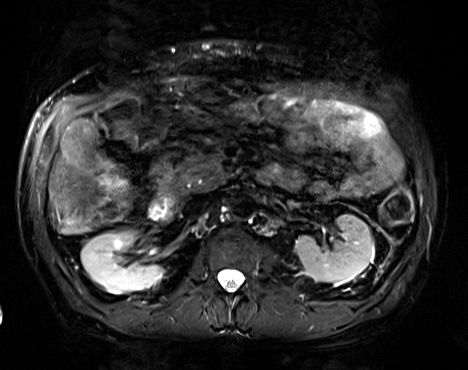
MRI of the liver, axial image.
T2 with fat suppression.
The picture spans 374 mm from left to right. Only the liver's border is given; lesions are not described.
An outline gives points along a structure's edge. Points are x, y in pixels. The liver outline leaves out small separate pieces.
Liver outline: 80,119 85,119 95,130 94,141 91,145 90,188 84,198 78,203 67,205 61,203 56,196 53,184 53,175 63,141 73,124.